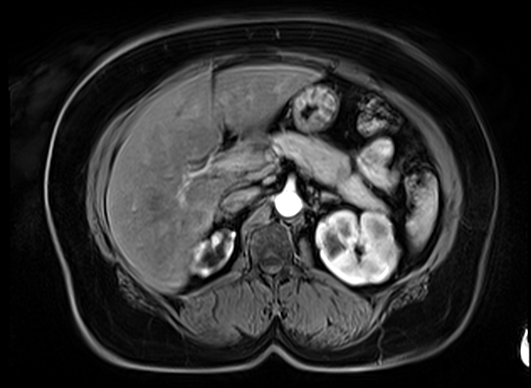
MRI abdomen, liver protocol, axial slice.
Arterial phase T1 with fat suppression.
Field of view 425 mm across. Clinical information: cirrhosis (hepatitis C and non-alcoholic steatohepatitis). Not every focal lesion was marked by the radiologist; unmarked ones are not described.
This image shows a lesion of 30 mm in segment VII. It is hyperenhancing in the arterial phase.
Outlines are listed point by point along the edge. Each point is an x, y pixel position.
The outline of the lesion runs through 197,202 211,202 212,205 211,223 209,227 202,232 195,232 190,226 190,208. On the whole exam it was read as LI-RADS category LR-5 (definitely HCC). Biopsy: well differentiated hepatocellular carcinoma.